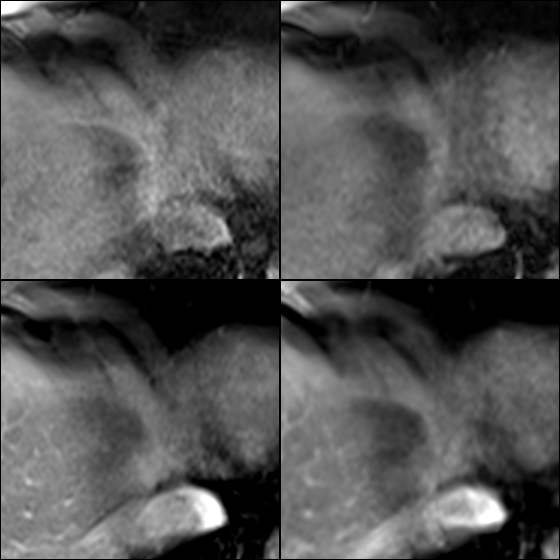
Hepatic MRI with gadolinium, four enlarged views of one part of the liver in one picture.
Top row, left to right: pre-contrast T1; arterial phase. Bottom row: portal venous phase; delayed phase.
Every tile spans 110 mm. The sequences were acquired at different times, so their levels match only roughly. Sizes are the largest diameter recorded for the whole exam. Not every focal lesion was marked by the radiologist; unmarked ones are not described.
IMPRESSION: No hepatocellular carcinoma was diagnosed in this patient. Background: cirrhosis.